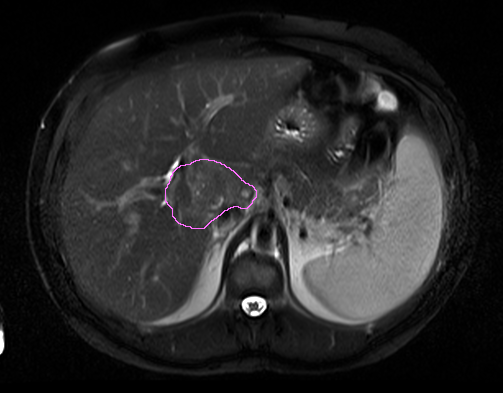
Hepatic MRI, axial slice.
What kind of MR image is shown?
T2 fat-sat.
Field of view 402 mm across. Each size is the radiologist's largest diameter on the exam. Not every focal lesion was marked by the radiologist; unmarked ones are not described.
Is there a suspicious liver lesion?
There is a 70 mm lesion in segment 1. It is slightly brighter than the liver on T2.
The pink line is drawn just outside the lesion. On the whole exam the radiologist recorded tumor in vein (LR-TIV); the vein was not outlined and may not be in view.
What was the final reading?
Recorded as hepatocellular carcinoma.